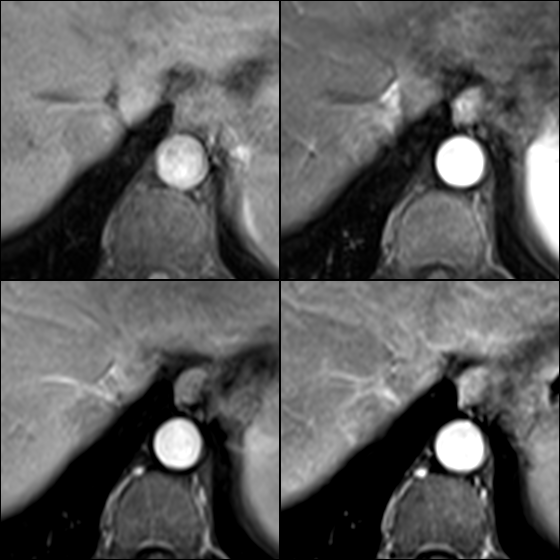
Hepatic MRI with extracellular contrast, four enlarged views of one part of the liver in one picture.
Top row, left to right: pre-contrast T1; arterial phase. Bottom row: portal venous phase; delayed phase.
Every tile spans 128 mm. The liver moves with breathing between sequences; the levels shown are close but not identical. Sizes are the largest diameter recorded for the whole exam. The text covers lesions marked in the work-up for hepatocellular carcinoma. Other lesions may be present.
There is a 3.2 cm lesion in segment VII. It is darker than the liver on pre-contrast T1. It is hyperenhancing in the arterial phase. It is darker than the liver in the portal venous phase (washout). It shows subtle washout in the delayed phase and has an enhancing capsule.
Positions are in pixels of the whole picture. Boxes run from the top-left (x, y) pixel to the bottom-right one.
Position of the lesion on the pre-contrast T1 tile: (67, 111) to (122, 163). Major LI-RADS features recorded: arterial phase hyperenhancement, washout and an enhancing capsule. LR-5, definitely HCC. Biopsy: moderately differentiated hepatocellular carcinoma.